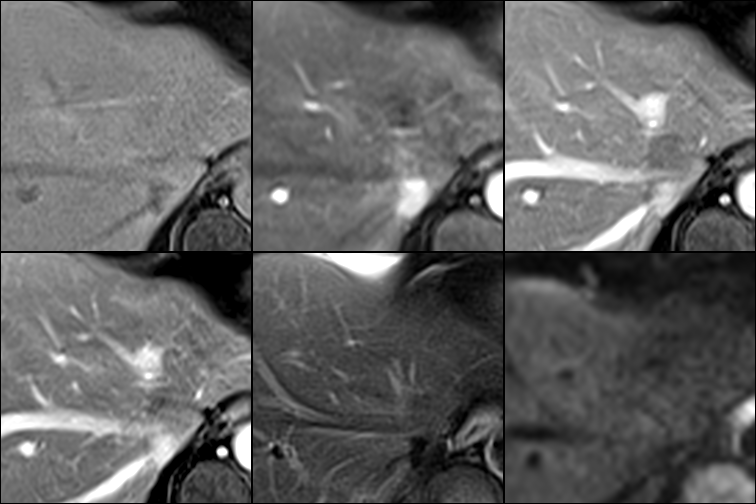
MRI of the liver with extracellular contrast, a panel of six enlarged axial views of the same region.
Tiles from left to right. Upper row: pre-contrast T1; arterial phase; portal venous phase. Lower row: delayed phase; fat-suppressed T2; high-b DWI.
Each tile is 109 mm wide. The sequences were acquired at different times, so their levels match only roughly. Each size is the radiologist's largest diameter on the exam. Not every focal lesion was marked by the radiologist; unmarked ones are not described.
This patient had no HCC. No cirrhosis was recorded.